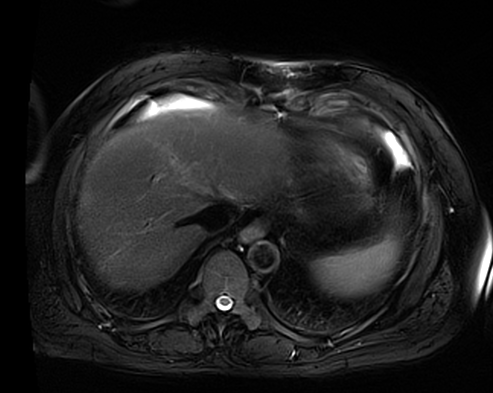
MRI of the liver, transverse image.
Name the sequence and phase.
T2 fat-sat.
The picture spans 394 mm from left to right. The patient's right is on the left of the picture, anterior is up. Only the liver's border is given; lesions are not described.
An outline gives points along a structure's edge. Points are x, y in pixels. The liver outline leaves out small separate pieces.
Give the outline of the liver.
Liver outline: 184,111 237,112 243,115 251,115 253,117 260,118 268,123 274,129 279,138 279,179 265,198 254,207 244,206 231,198 213,198 202,204 194,212 178,218 172,226 174,228 186,228 192,225 197,226 204,231 204,237 201,242 193,249 181,267 164,282 147,291 120,291 105,283 96,273 80,242 79,199 86,174 94,158 123,130 136,124 142,124 146,121 152,120 158,115 166,112.